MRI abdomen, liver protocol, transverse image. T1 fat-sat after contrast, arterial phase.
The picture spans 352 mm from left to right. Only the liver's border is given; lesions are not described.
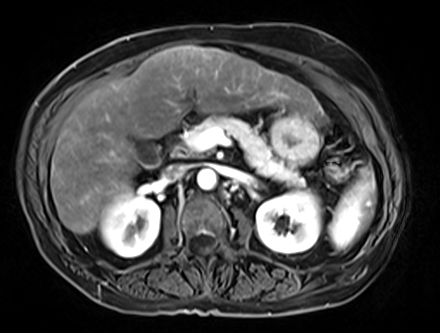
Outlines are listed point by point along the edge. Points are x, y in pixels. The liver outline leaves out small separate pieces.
The outline of the liver runs through 176,49 203,49 235,56 249,61 284,81 303,87 312,100 313,108 292,103 268,103 241,110 212,110 203,105 196,105 183,110 166,127 158,132 124,134 123,138 126,145 133,153 130,166 117,176 105,195 102,197 98,214 90,227 86,229 72,225 65,220 59,208 55,198 55,189 52,177 55,151 64,128 70,118 90,97 131,78 162,53.